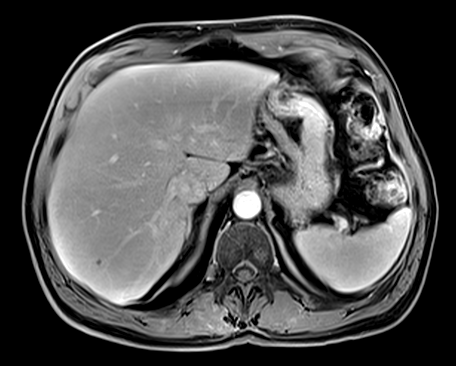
MRI of the liver, axial image.
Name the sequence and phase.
Portal venous phase T1 with fat suppression.
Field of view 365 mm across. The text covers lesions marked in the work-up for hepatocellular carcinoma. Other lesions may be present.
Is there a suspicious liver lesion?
No hepatocellular carcinoma was diagnosed in this patient. No cirrhosis was recorded.
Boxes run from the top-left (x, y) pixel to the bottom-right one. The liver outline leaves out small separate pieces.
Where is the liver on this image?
Bounding box of the liver: (50, 62) to (274, 297).